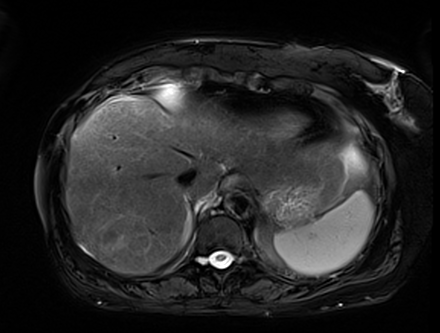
MRI abdomen, liver protocol, axial image.
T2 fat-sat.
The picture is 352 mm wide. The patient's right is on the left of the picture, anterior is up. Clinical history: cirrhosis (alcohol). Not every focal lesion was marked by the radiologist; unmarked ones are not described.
- Findings: A lesion of 30 mm in segment 7 is seen. It has nearly the same signal as the liver on T2. It is cut away from its widest part here.
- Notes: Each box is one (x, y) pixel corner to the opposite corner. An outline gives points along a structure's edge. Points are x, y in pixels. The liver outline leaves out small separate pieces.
- Position: The lesion lies within (102, 230) to (120, 253).
- Impression: Reading of the full exam: LI-RADS category LR-5 (definitely HCC). HCC by imaging criteria.
Liver outline: 119,99 141,101 155,109 164,110 169,115 172,114 173,109 186,113 191,110 204,109 238,125 252,136 262,141 276,145 284,145 286,147 320,148 330,154 336,162 341,170 341,177 333,193 325,202 325,196 329,189 327,181 318,181 312,178 293,178 286,179 276,184 262,185 252,173 232,165 226,155 215,155 211,160 216,171 210,183 196,196 191,196 185,199 184,224 175,245 165,259 143,271 131,271 129,269 121,268 96,255 83,242 74,230 72,223 72,209 70,206 72,162 81,132 84,129 84,126 100,110.